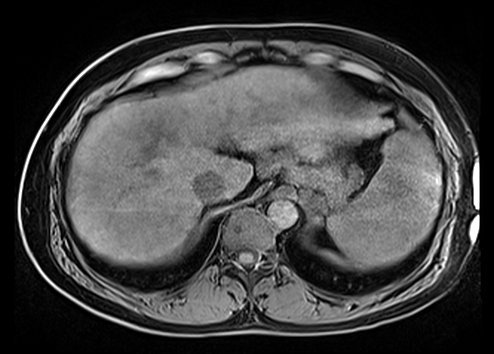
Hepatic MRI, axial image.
Pre-contrast T1 with fat suppression.
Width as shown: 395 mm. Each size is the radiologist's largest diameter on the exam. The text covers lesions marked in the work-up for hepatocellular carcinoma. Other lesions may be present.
Description: There is a 37 mm lesion in segment 2. It is about isointense to the liver on pre-contrast T1.
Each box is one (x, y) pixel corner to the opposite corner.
Position of the lesion: (295, 127) to (330, 157).